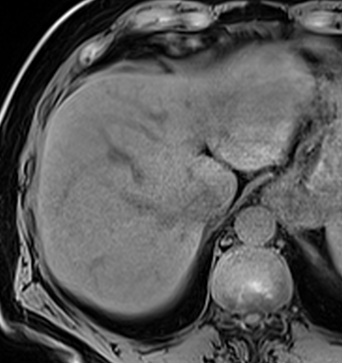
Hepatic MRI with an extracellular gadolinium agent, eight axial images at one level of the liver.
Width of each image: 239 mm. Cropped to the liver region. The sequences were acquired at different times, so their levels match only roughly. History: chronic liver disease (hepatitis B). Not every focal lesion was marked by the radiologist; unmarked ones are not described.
Image 1 of 8: Pre-contrast T1 with fat suppression.
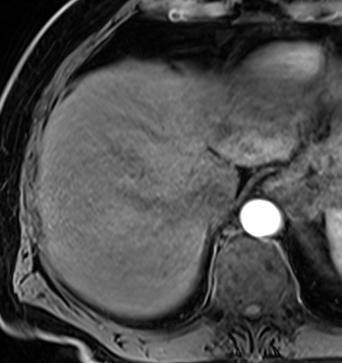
Image 2 of 8: Arterial phase, first of three in one breath-hold.
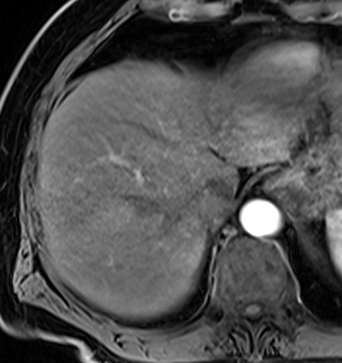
Image 3 of 8: Second of three arterial acquisitions.
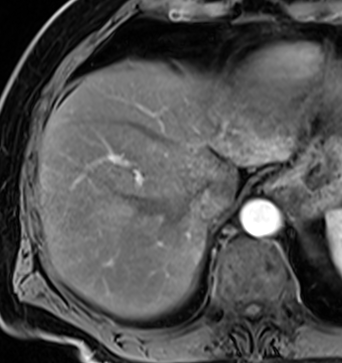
Image 4 of 8: Third of three arterial acquisitions.
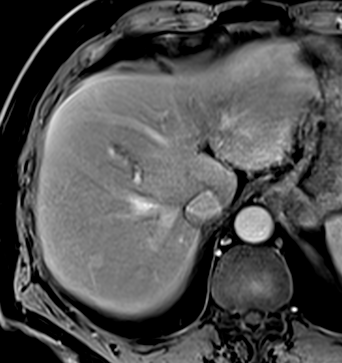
Image 5 of 8: Portal venous phase T1 with fat suppression.
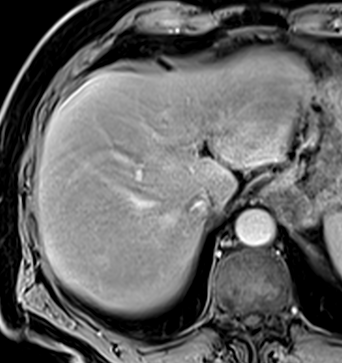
Image 6 of 8: Delayed phase T1 with fat suppression.
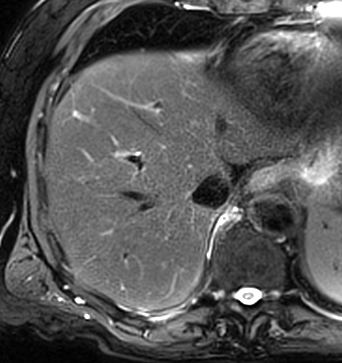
Image 7 of 8: Fat-suppressed T2.
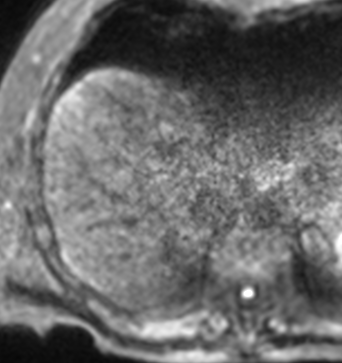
Image 8 of 8: DWI at high b-value (b = 800).
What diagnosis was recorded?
No hepatocellular carcinoma was diagnosed in this patient.